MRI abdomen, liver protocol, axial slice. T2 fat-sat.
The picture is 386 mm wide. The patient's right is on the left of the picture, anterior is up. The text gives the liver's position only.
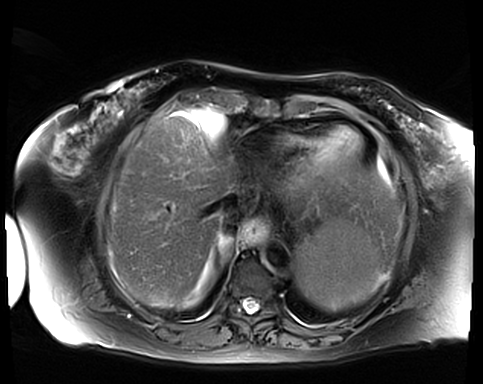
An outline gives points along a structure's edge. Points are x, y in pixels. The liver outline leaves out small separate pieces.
The liver's border passes through 171,117 184,118 192,123 202,132 206,142 217,156 225,155 227,157 231,177 233,179 233,185 230,190 207,198 198,207 198,224 200,226 216,222 213,228 209,248 204,259 199,265 199,270 192,283 178,294 161,297 155,294 142,292 127,280 127,277 118,265 114,253 114,226 117,218 117,203 121,193 121,183 133,151 157,124 160,124. Another part of it: 356,170 361,172 371,182 377,185 390,198 391,239 384,261 382,260 379,248 371,234 356,219 347,218 343,215 330,212 298,211 299,206 312,194 322,187.